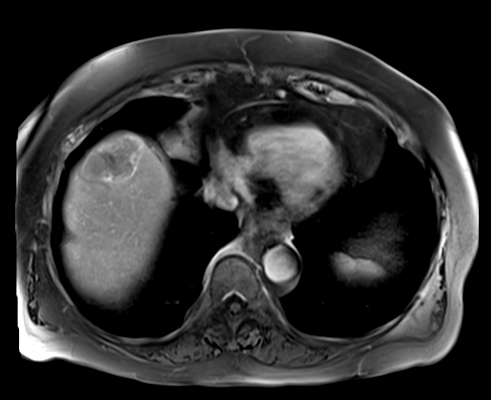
Liver MRI, axial image.
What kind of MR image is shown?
Fat-suppressed T1, delayed phase.
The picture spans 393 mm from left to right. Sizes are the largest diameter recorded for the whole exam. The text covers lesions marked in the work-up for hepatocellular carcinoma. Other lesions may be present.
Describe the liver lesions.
A 57 mm segment 8 observation is seen. It washes out in the delayed phase and has an enhancing capsule.
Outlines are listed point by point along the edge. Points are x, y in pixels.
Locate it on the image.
The outline of the observation runs through (120, 135) (136, 136) (143, 143) (143, 153) (131, 177) (125, 181) (94, 180) (89, 178) (84, 171) (87, 159) (99, 147) (110, 139).
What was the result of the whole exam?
Reading of the full exam: LI-RADS category LR-5 (definitely HCC). HCC by imaging criteria.